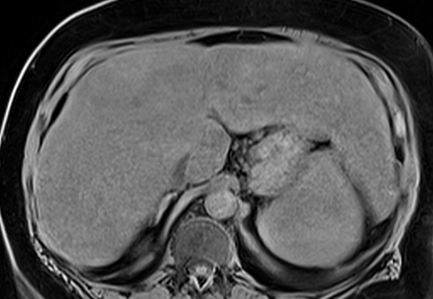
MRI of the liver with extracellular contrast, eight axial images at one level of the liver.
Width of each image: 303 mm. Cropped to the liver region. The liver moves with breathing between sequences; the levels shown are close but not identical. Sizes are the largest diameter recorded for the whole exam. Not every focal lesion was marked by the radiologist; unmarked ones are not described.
Image 1 of 8: Pre-contrast T1 with fat suppression.
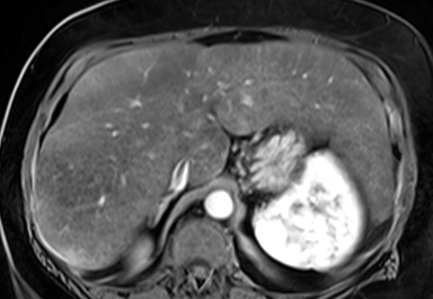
Image 2 of 8: Fat-suppressed T1, arterial phase.
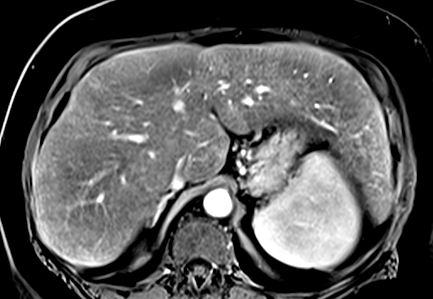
Image 3 of 8: Fat-suppressed T1, portal venous phase.
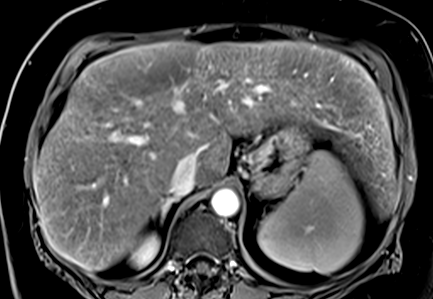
Image 4 of 8: Delayed phase T1 with fat suppression.
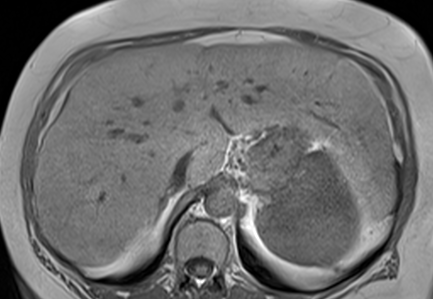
Image 5 of 8: In-phase T1.
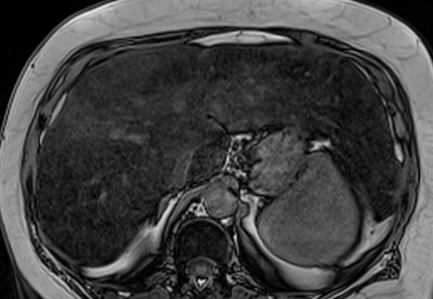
Image 6 of 8: Opposed-phase T1.
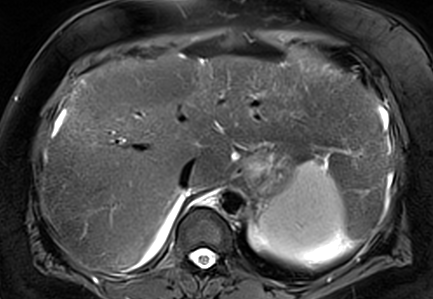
Image 7 of 8: T2 fat-sat.
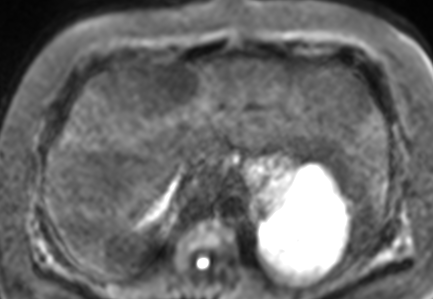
Image 8 of 8: DWI at high b-value, b800.
{"impression": "No hepatocellular carcinoma was diagnosed in this patient. The liver is cirrhotic."}